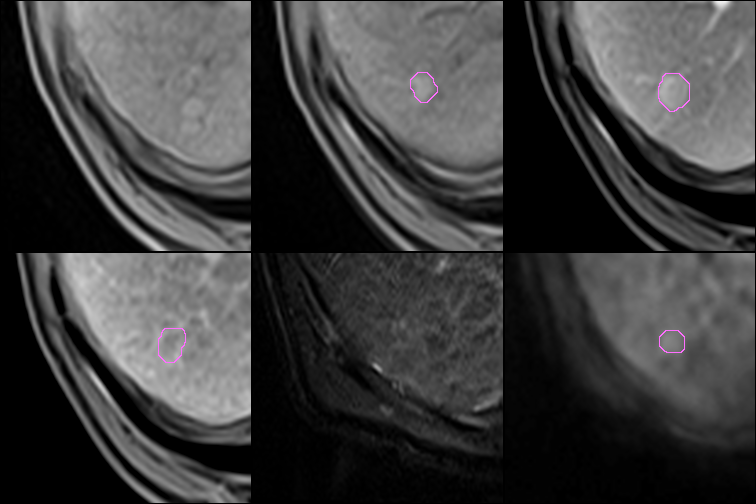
MRI abdomen, liver protocol with gadolinium, six enlarged views of one part of the liver in one picture.
Top row, left to right: pre-contrast T1; arterial phase; portal venous phase. Bottom row: delayed phase; fat-suppressed T2; high-b DWI.
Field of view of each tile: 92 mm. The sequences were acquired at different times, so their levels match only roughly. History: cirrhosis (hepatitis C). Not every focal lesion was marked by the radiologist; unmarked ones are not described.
A 15 mm lesion in segment VII is seen. It enhances more than the liver in the arterial phase. It stays brighter than the liver in the portal venous phase (no washout). It is darker than the liver in the delayed phase (washout) and is bordered by an enhancing capsule. It is slightly brighter than the liver on high b-value diffusion. It is not visible on pre-contrast T1.
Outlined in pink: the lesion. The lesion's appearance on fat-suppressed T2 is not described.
LR-5, definitely HCC. HCC by imaging criteria.